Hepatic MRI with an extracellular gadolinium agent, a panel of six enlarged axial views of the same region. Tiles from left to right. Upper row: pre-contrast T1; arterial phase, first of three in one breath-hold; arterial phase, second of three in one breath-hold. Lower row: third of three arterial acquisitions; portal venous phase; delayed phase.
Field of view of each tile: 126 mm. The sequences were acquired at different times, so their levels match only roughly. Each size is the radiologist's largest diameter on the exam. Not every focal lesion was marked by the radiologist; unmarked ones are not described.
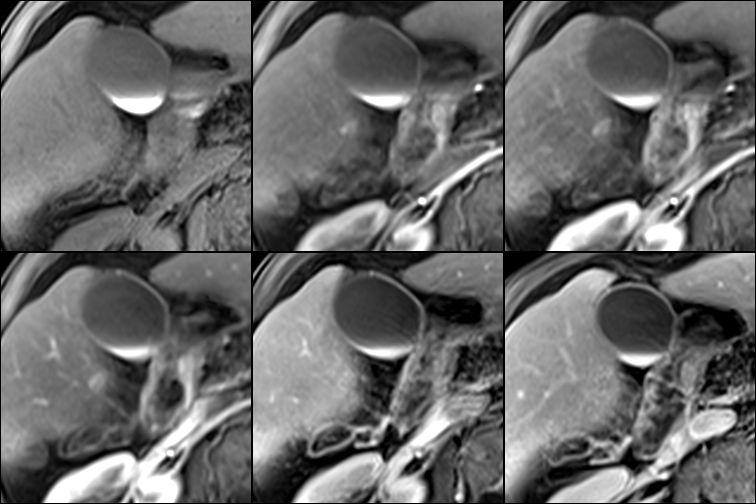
- Findings: This image shows a lesion of 15 mm in segment 5. It is hypointense on pre-contrast T1. It enhances more than the liver in the arterial phase. It does not wash out in the portal venous phase and shows no capsule. It has nearly the same signal as the liver in the delayed phase. These views pass off its widest part.
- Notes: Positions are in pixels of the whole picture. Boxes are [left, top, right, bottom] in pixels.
- Position: On the third arterial phase tile, the lesion lies within [90, 372, 107, 393].
- Impression: Lesion of 15 mm in segment 5. LI-RADS category LR-4 (probably HCC). The major features alone give LR-3; ancillary features allow a step up to LR-4. Biopsy showed moderately differentiated hepatocellular carcinoma.